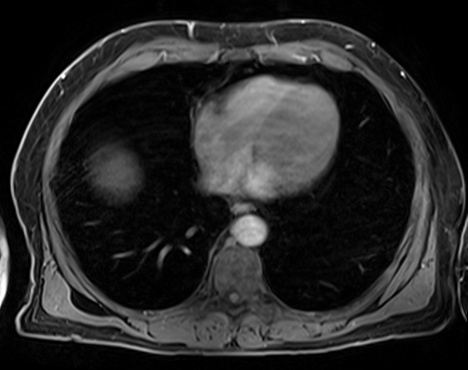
Liver MRI, axial slice.
T1 fat-sat after contrast, arterial phase.
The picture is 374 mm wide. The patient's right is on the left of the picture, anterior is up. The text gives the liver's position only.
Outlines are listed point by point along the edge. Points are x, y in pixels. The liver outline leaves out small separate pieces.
The liver's border passes through (113, 143) (121, 143) (130, 149) (134, 153) (140, 166) (140, 179) (137, 188) (134, 192) (124, 198) (112, 197) (104, 194) (97, 187) (94, 178) (94, 169) (97, 157) (104, 149).